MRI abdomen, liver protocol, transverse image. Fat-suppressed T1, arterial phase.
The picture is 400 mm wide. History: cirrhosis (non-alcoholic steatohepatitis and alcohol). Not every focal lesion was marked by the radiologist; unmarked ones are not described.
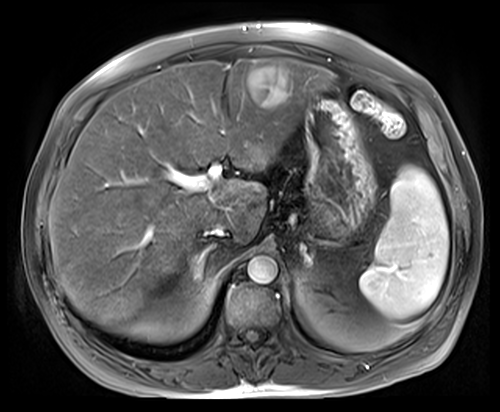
Findings: This image shows a 42 mm segment 3 mass. It enhances more than the liver in the arterial phase.
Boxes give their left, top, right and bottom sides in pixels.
The mass lies within left=248, top=67, right=287, bottom=107.
Summary: On the whole exam it was read as LR-5 (definitely HCC). HCC by imaging criteria.